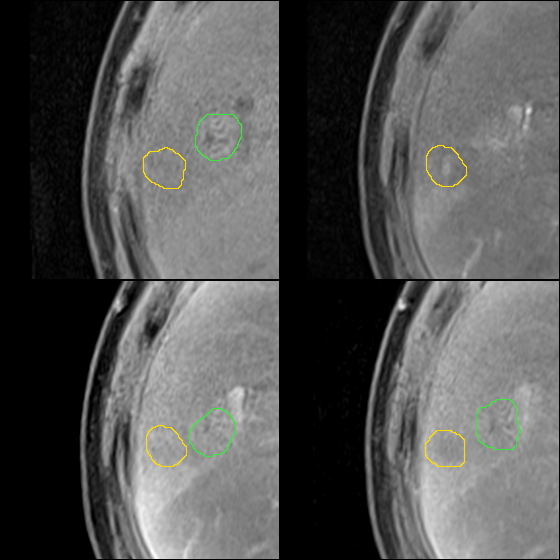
MRI abdomen, liver protocol with an extracellular gadolinium agent, a panel of four enlarged axial views of the same region.
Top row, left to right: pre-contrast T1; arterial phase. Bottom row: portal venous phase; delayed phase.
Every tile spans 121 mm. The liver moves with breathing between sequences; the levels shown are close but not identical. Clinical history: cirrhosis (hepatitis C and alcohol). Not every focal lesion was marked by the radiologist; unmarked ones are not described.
This image shows a lesion of 21 mm in segment VIII. It is about isointense to the liver on pre-contrast T1. It is about isointense to the liver in the arterial phase. It is darker than the liver in the portal venous phase (washout). It shows washout in the delayed phase. The radiologist also recorded an enhancing capsule. Arterial phase hyperenhancement was recorded for this lesion but is not obvious on these views.
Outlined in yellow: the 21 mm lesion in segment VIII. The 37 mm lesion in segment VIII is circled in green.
Major features: arterial phase hyperenhancement, washout and an enhancing capsule. LI-RADS category LR-5 (definitely HCC). Diagnosed as hepatocellular carcinoma on imaging. Another marked finding is a lesion of 37 mm in segment VIII (LR-5, biopsy-proven HCC).